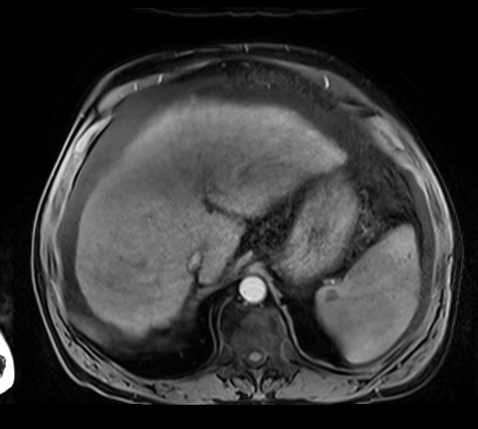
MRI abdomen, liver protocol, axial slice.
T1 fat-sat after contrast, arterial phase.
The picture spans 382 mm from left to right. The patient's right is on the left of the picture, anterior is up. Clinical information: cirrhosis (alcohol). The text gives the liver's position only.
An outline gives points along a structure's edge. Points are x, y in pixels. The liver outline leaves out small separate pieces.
The liver's border passes through 207,107 270,110 290,117 329,145 339,156 338,161 296,176 272,201 256,212 238,210 208,195 198,195 198,204 207,212 215,216 225,216 239,226 240,229 231,248 213,278 203,280 202,272 207,255 203,245 196,246 185,257 182,263 182,266 189,276 189,280 182,297 172,314 162,321 154,322 135,329 122,326 94,305 83,286 81,271 81,234 87,217 87,212 100,186 112,174 142,133 151,124 173,112.